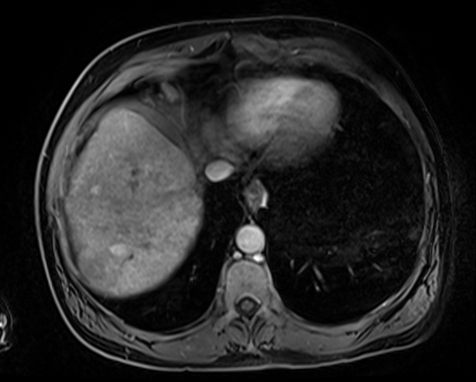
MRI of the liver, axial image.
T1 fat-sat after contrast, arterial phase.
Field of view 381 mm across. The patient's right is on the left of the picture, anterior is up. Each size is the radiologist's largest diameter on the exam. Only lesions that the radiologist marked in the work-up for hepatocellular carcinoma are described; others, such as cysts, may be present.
There is a 1.3 cm lesion in segment 7. It shows arterial phase hyperenhancement.
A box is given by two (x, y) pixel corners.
Bounding box of the lesion: (112, 245)-(125, 255). Box from a second reader's outline: (111, 245)-(127, 255).